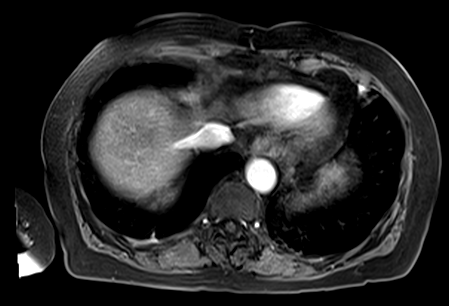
Hepatic MRI, T1 fat-sat after contrast, portal venous phase, seven axial slices through the liver from superior to inferior.
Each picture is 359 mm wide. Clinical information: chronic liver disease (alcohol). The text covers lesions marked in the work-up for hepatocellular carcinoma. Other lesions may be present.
Image 1 of 7
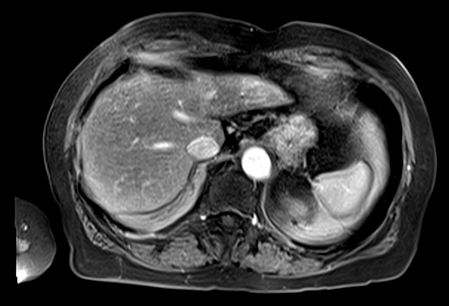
Image 2 of 7
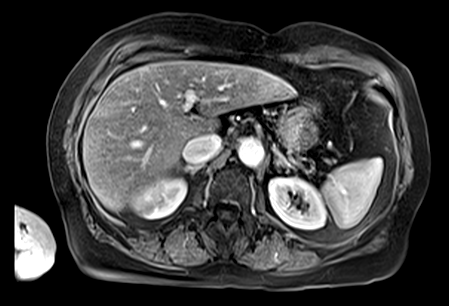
Image 3 of 7
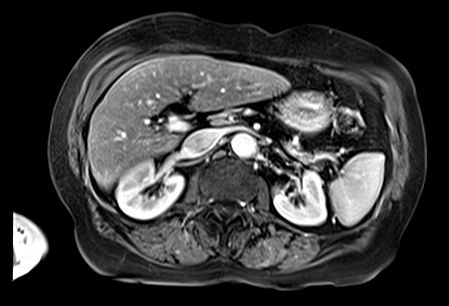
Image 4 of 7
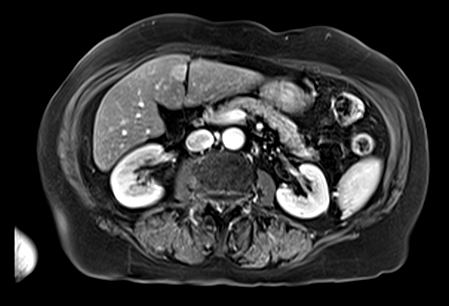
Image 5 of 7: A 14 mm segment IV observation is brighter than the liver in the portal venous phase and is bordered by an enhancing capsule.
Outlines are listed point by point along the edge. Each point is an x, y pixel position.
Outline of the observation: (179, 65) (186, 65) (184, 78) (182, 80) (179, 80) (173, 75) (173, 68).
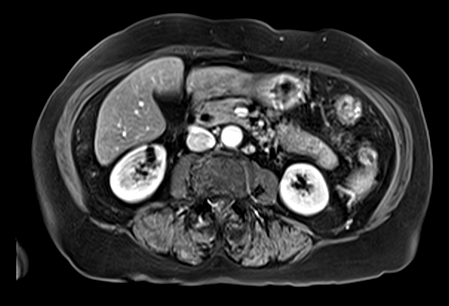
Image 6 of 7
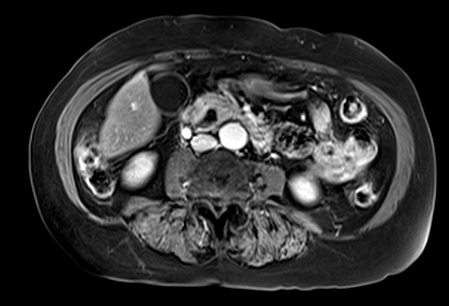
Image 7 of 7
Impression: Marked on the whole exam (one): observation of 14 mm in segment IV, LR-5, biopsy-proven HCC. Single tumor, very early stage by the Barcelona criteria. Background liver as recorded for the exam: no cirrhotic distortion.